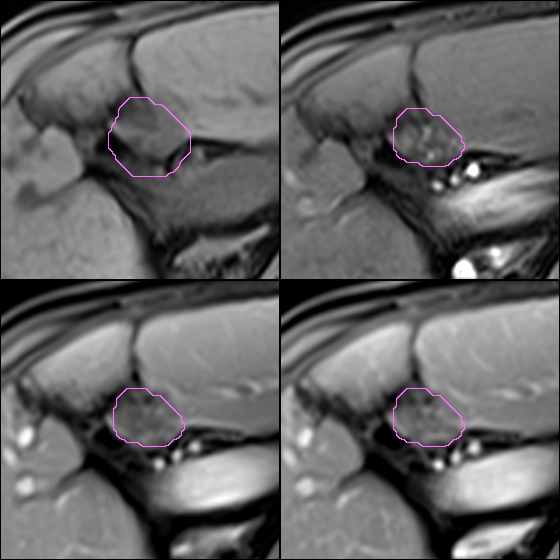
MRI of the liver with gadolinium, a panel of four enlarged axial views of the same region.
Tiles from left to right. Upper row: pre-contrast T1; arterial phase. Lower row: portal venous phase; delayed phase.
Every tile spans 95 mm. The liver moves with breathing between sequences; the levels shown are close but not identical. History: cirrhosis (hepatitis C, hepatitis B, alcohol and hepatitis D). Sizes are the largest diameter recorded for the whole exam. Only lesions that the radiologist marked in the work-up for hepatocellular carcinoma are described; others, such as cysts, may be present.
An observation of 26 mm in segment 3 is seen. It is hypointense on pre-contrast T1. It is darker than the liver in the arterial phase. It is darker than the liver in the portal venous phase (washout). It washes out in the delayed phase. The radiologist also recorded an enhancing capsule. Arterial phase hyperenhancement was recorded for this lesion but is not obvious on these views. These views pass off its widest part.
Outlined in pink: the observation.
LR-5 (definitely HCC). Biopsy showed poorly differentiated hepatocellular carcinoma.